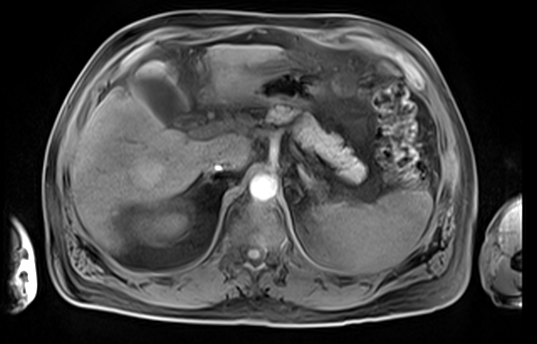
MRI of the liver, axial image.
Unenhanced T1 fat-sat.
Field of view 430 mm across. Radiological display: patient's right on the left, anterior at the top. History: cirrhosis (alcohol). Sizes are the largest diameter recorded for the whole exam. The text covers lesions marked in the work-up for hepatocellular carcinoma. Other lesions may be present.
- Findings: A 3.4 cm mass in segment 5 is seen. It is hyperintense on pre-contrast T1.
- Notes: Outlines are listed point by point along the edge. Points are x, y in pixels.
- Position: Outline of the mass: 143,158 148,158 151,161 155,161 162,167 162,176 158,182 151,187 135,184 129,175 129,168 136,161.
- Impression: With all sequences, the radiologist's category is LI-RADS category LR-5 (definitely HCC). Tissue diagnosis: well differentiated HCC.